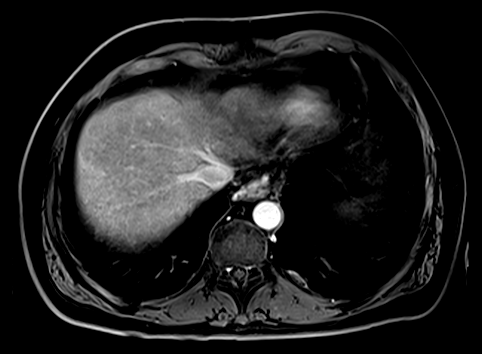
Hepatic MRI, axial slice.
Delayed phase T1 with fat suppression.
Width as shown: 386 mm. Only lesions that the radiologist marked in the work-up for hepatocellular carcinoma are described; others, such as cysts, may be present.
Reading: This image shows a lesion of 12 mm in segment 4. It is about isointense to the liver in the delayed phase and has an enhancing capsule. Washout in the delayed phase was recorded for this lesion and is subtle at most on this image.
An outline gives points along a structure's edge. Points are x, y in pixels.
Outline of the lesion: 173,112 178,114 178,119 175,122 171,122 169,119 169,114.
Summary: Reading of the full exam: LR-5, definitely HCC. Diagnosed as hepatocellular carcinoma on imaging.